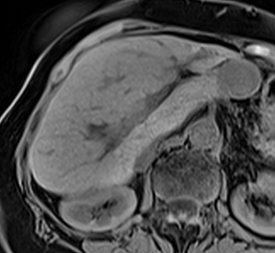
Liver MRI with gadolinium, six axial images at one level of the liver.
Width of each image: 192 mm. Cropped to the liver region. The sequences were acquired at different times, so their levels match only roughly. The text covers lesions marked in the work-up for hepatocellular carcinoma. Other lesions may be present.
Image 1: Fat-suppressed T1 before contrast. An observation of 3.2 cm in the liver is hypointense on pre-contrast T1.
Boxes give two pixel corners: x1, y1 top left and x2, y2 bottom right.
Bounding box of the observation: x1=218 y1=60 x2=259 y2=97.
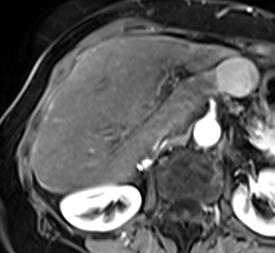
Image 2: T1 fat-sat after contrast, arterial phase. The observation enhances more than the liver in the arterial phase. Bounding box of the observation: x1=218 y1=58 x2=257 y2=95.
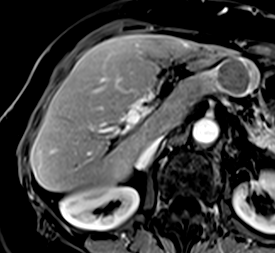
Image 3: Fat-suppressed T1, portal venous phase. The observation is darker than the liver in the portal venous phase (washout) and has an enhancing capsule. Bounding box of the observation: x1=216 y1=59 x2=259 y2=95.
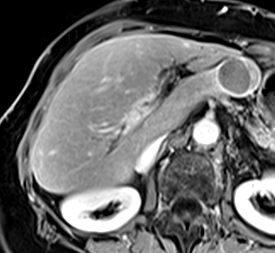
Image 4: Fat-suppressed T1, delayed phase. The observation washes out in the delayed phase and is bordered by an enhancing capsule. Position of the observation: x1=216 y1=57 x2=261 y2=95.
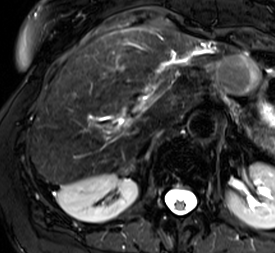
Image 5: T2 with fat suppression. The observation is mildly hyperintense on T2. Position of the observation: x1=216 y1=55 x2=261 y2=95.
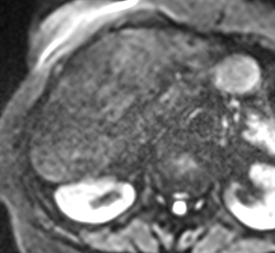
Image 6: DWI at high b-value, b800. The observation has high signal on high b-value diffusion. Position of the observation: x1=217 y1=54 x2=259 y2=93.
{"impression": "3.2 cm observation in the liver. Major features: arterial phase hyperenhancement, washout and an enhancing capsule. Further features on the exam: fat in the lesion and necrosis. LR-5 (definitely HCC). Tissue diagnosis: moderately differentiated HCC."}